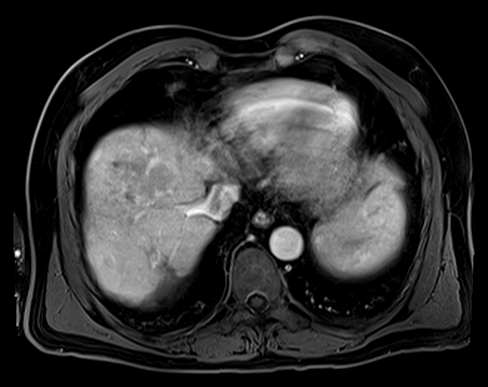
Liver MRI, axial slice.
T1 fat-sat after contrast, portal venous phase.
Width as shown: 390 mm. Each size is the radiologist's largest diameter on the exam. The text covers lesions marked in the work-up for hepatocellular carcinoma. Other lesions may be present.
There is a 70 mm segment 8 observation. It shows washout in the portal venous phase. The radiologist also recorded an enhancing capsule in the portal venous phase.
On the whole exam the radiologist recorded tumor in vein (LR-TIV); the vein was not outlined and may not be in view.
Recorded as hepatocellular carcinoma.